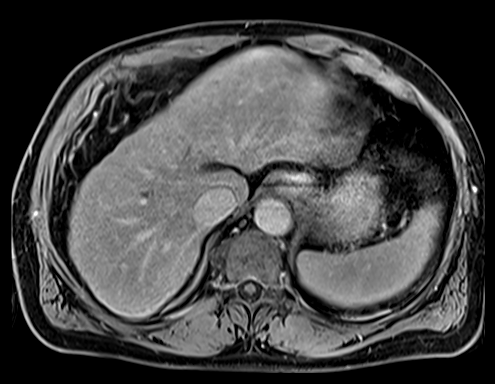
MRI of the liver, axial slice.
Fat-suppressed T1, delayed phase.
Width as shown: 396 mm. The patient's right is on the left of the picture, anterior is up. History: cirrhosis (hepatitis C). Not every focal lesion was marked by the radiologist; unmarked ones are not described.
FINDINGS: Observation of 21 mm in segment 6. It has nearly the same signal as the liver in the delayed phase. The radiologist also recorded an enhancing capsule in the delayed phase. Washout in the delayed phase was recorded for this lesion and is subtle at most on this image.
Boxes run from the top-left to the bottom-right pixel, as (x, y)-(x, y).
Position of the observation: (164, 191)-(180, 213).
Impression: On the whole exam it was read as LI-RADS category LR-5 (definitely HCC). Tissue diagnosis: well differentiated HCC.